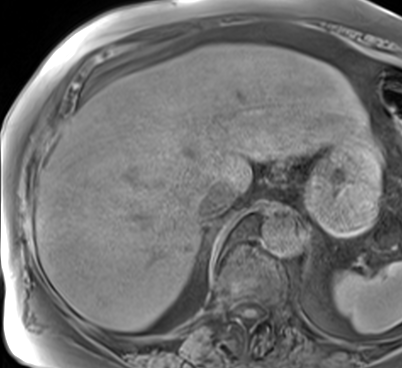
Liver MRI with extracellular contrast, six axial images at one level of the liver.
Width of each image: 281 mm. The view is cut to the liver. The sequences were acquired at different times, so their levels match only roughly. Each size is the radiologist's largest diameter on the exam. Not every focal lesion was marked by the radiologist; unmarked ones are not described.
Image 1 of 6: Unenhanced T1 fat-sat. An observation of 12 mm in segment 6 is visible on pre-contrast T1.
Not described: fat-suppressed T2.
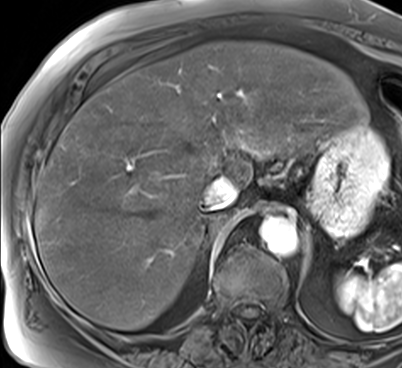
Image 2 of 6: Fat-suppressed T1, arterial phase. The observation in segment 6 has nearly the same signal as the liver in the arterial phase.
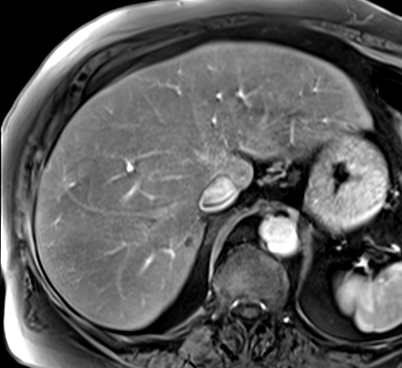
Image 3 of 6: Portal venous phase T1 with fat suppression. The observation in segment 6 washes out in the portal venous phase and is bordered by an enhancing capsule.
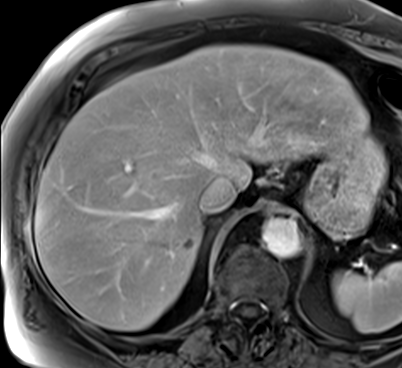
Image 4 of 6: Fat-suppressed T1, delayed phase. The observation in segment 6 washes out in the delayed phase.
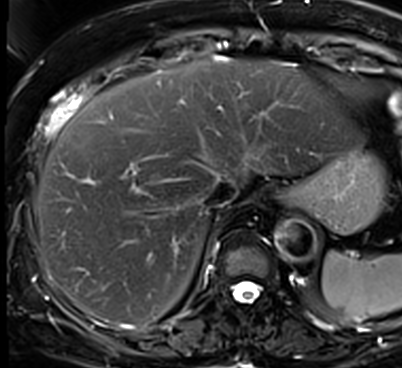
Image 5 of 6: Fat-suppressed T2.
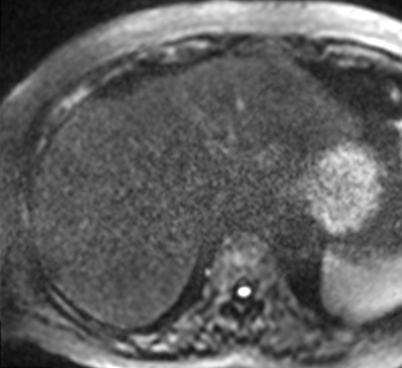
Image 6 of 6: DWI at high b-value (b = 800 s/mm²). The observation in segment 6 has no correlate on high b-value diffusion.
Arterial phase hyperenhancement was recorded for this lesion but is not obvious on these images. Major LI-RADS features recorded: arterial phase hyperenhancement, washout and an enhancing capsule. Also recorded: fat in the lesion. LI-RADS category LR-5 (definitely HCC). Diagnosed as hepatocellular carcinoma on imaging. Also in view: a 13 mm observation in segment 8 (LR-5, HCC by imaging).